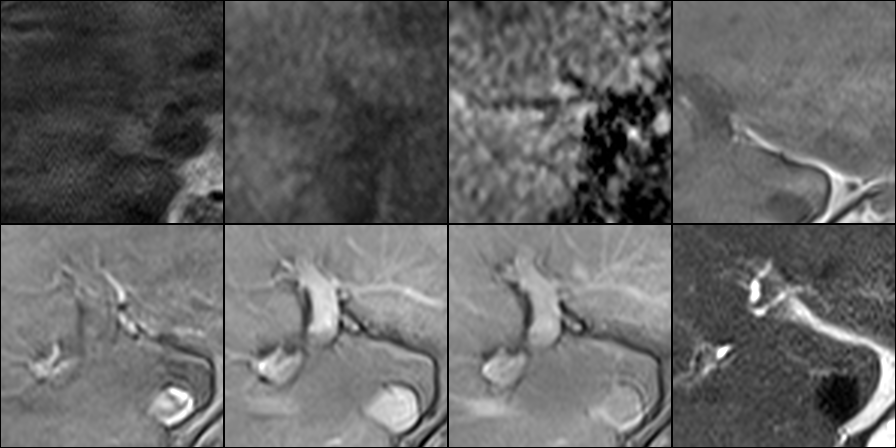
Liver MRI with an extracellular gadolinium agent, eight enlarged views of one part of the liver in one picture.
Top row, left to right: T2 with incomplete fat suppression; high-b DWI; ADC map; pre-contrast T1. Bottom row: arterial phase; portal venous phase; delayed phase; T2 HASTE.
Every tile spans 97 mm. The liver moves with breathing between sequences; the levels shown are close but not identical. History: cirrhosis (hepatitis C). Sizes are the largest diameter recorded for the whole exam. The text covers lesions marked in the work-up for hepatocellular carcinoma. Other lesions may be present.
- Impression: This patient had no HCC.